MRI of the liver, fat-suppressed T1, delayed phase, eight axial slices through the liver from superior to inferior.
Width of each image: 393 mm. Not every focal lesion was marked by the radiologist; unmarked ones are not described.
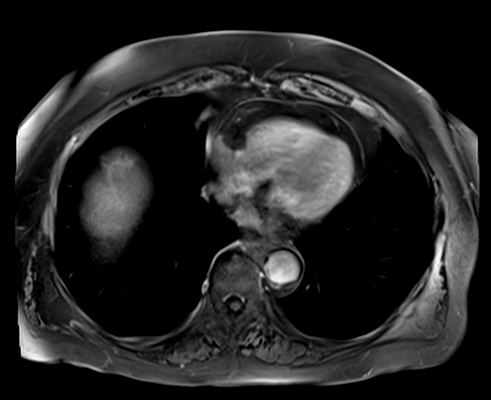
Image 1 of 8
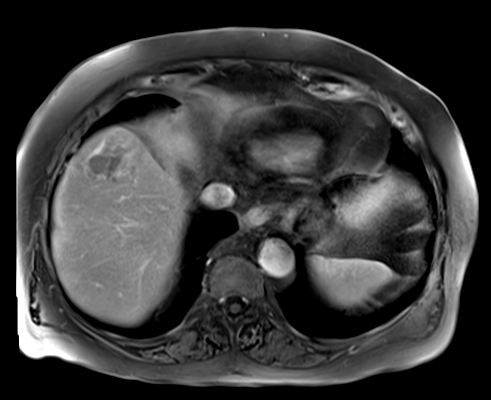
Image 2 of 8: A 57 mm segment VIII mass washes out in the delayed phase and has an enhancing capsule.
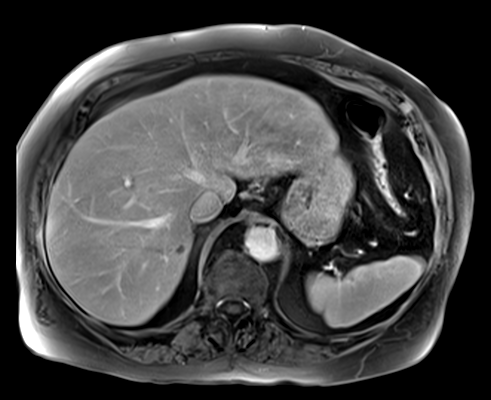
Image 3 of 8: A 12 mm nodule in segment VI shows washout in the delayed phase.
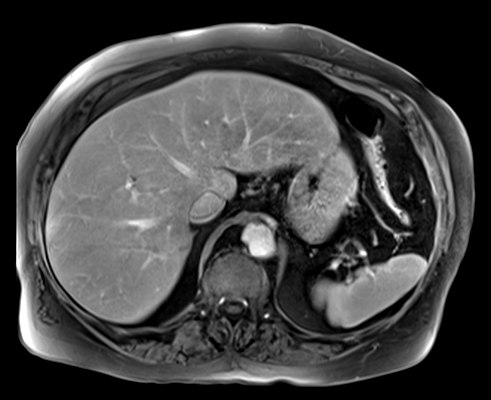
Image 4 of 8: A 13 mm segment VIII nodule is darker than the liver in the delayed phase (washout) and has an enhancing capsule. The nodule in segment VI is seen again.
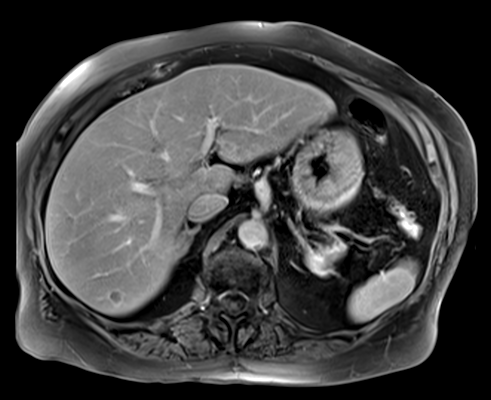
Image 5 of 8: A 16 mm segment VII nodule washes out in the delayed phase and has an enhancing capsule.
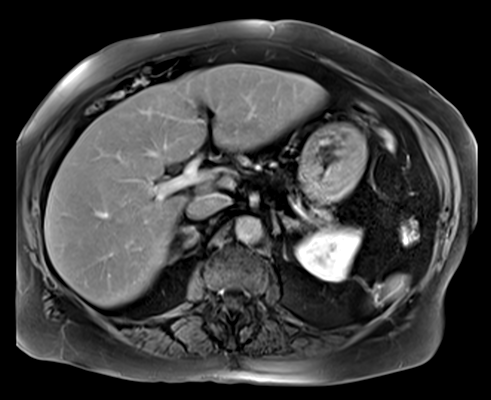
Image 6 of 8
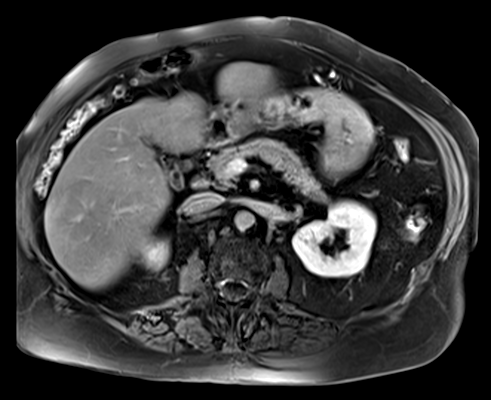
Image 7 of 8
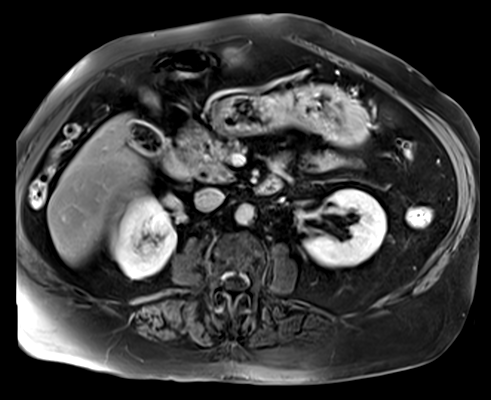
Image 8 of 8
Impression: Four lesions marked on this exam: 13 mm nodule in segment VIII, LR-5, HCC by imaging; 12 mm segment VI nodule, LR-5, HCC by imaging; nodule of 16 mm in segment VII, LR-5, HCC by imaging; 57 mm mass in segment VIII, LR-5, HCC by imaging. Recorded pattern: multiple tumors; Barcelona criteria: beyond early stage. Known cirrhosis. The radiologist recorded mild cirrhotic distortion.